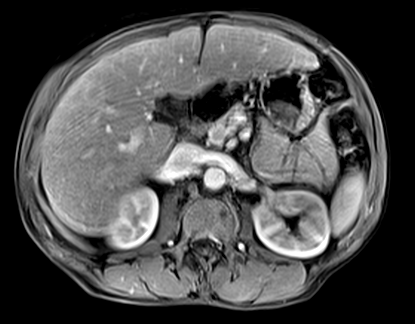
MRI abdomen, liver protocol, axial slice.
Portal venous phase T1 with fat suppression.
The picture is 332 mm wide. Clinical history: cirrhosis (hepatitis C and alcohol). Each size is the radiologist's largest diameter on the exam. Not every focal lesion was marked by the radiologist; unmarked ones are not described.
Reading: A 22 mm observation in segment 5 is seen. It is about isointense to the liver in the portal venous phase and has an enhancing capsule. Washout in the portal venous phase was recorded for this lesion and is subtle at most on this image.
Impression: Reading of the full exam: LI-RADS LR-5. Biopsy showed poorly differentiated hepatocellular carcinoma.